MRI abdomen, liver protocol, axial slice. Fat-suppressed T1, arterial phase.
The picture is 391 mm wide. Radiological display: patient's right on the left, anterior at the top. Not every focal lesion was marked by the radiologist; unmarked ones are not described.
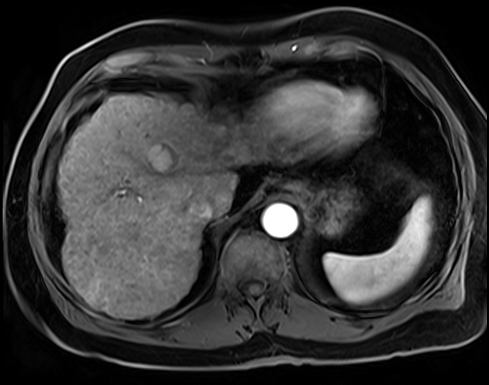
Findings: There is a lesion of 3.1 cm in segment 4. It enhances more than the liver in the arterial phase.
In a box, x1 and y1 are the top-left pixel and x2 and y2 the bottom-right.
Bounding box of the lesion: x1=148 y1=141 x2=180 y2=172.
Conclusion: Reading of the full exam: LR-5 (definitely HCC). Diagnosed as hepatocellular carcinoma on imaging.